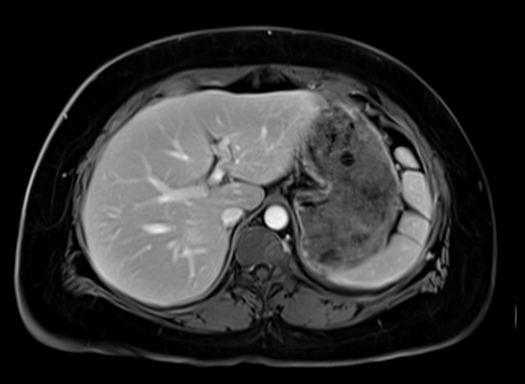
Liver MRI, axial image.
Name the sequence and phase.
T1 fat-sat after contrast, delayed phase.
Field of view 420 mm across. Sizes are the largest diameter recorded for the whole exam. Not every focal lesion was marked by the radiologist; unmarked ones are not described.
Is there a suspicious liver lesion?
A 21 mm segment 7 lesion is seen. It has nearly the same signal as the liver in the delayed phase and shows no capsule. It is cut away from its widest part here. Washout in the delayed phase was recorded for this lesion and is subtle at most on this image.